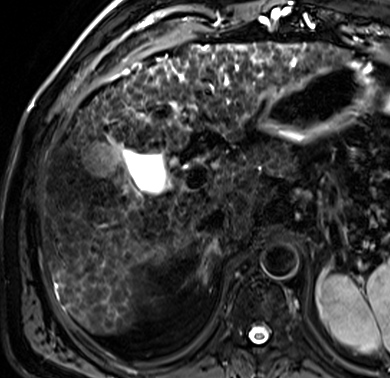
Hepatic MRI with an extracellular gadolinium agent, six matched axial images.
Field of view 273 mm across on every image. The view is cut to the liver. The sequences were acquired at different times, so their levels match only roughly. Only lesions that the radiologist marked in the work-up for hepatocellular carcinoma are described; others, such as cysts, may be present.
(1/6) T2 with fat suppression. A 48 mm segment 5 lesion is brighter than the liver on T2.
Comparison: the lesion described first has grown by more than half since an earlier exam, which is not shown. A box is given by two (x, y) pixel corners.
The lesion lies within (82, 142)-(119, 176).
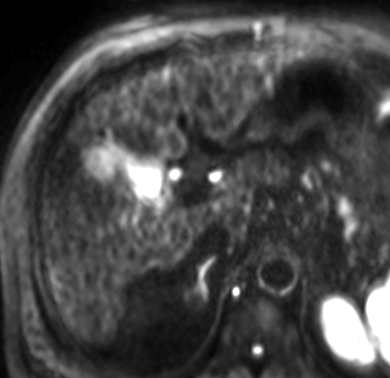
(2/6) DWI at high b-value, b600. The lesion is much brighter than the liver on high b-value diffusion. The lesion lies within (82, 141)-(122, 180).
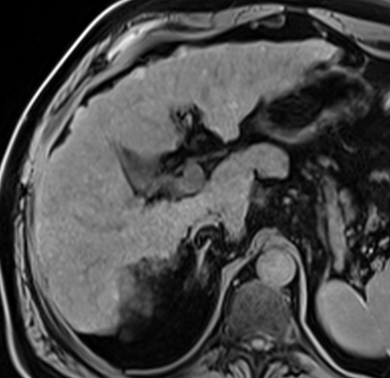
(3/6) Fat-suppressed T1 before contrast. The lesion has no correlate on pre-contrast T1.
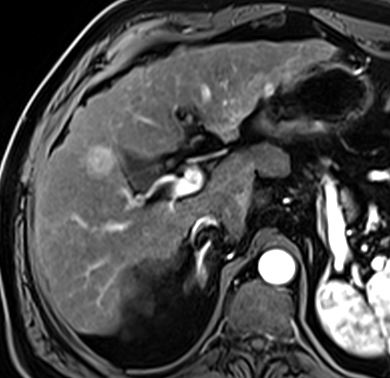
(4/6) Fat-suppressed T1, arterial phase. The lesion is hyperenhancing in the arterial phase. Position of the lesion: (86, 144)-(115, 179).
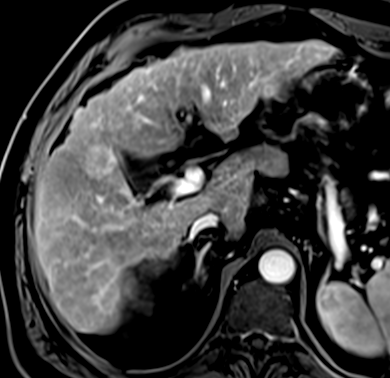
(5/6) Portal venous phase T1 with fat suppression. The lesion is brighter than the liver in the portal venous phase. Position of the lesion: (86, 144)-(115, 179).
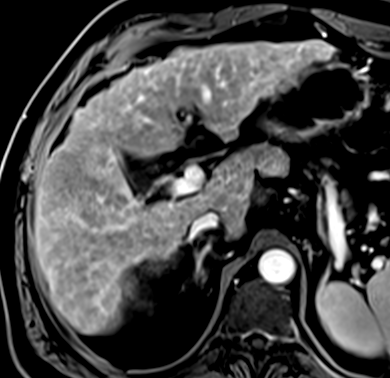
(6/6) Delayed phase T1 with fat suppression. The lesion has nearly the same signal as the liver in the delayed phase. Bounding box of the lesion: (79, 146)-(117, 177).
FINDINGS: The radiologist also recorded an enhancing capsule. Washout was recorded for this lesion and is subtle at most on these images. These views pass off its widest part.
Summary: 48 mm segment 5 lesion. Major LI-RADS features recorded: arterial phase hyperenhancement, washout, an enhancing capsule and threshold growth. LI-RADS category LR-5 (definitely HCC). Biopsy showed well differentiated hepatocellular carcinoma.